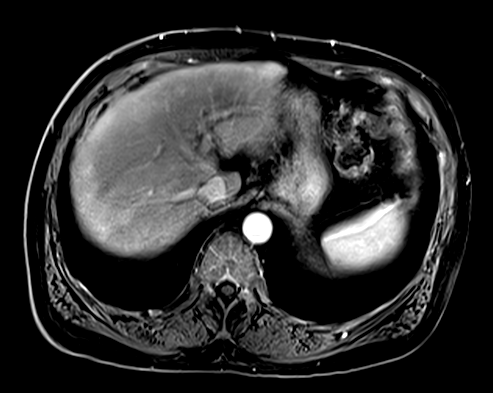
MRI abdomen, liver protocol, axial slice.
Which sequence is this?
Portal venous phase T1 with fat suppression.
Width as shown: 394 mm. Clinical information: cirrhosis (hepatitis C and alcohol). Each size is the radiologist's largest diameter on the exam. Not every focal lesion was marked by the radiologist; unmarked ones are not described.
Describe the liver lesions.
This image shows a 9 mm lesion in segment 4. It is about isointense to the liver in the portal venous phase and shows no capsule. Washout in the portal venous phase was recorded for this lesion and is subtle at most on this image.
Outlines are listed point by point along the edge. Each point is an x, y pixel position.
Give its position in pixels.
Outline of the lesion: 178,86 182,90 182,96 177,97 175,94 175,89.